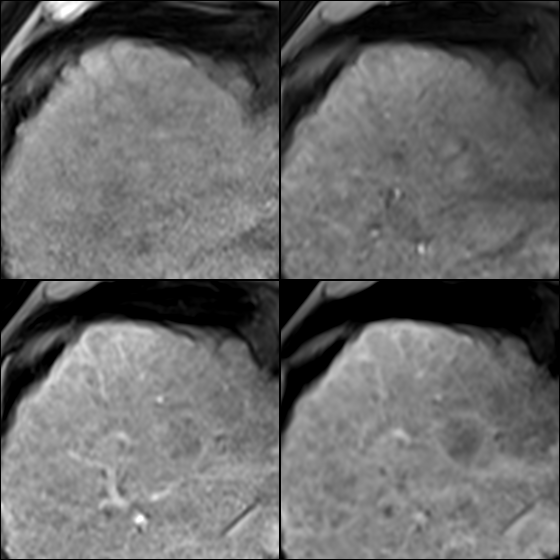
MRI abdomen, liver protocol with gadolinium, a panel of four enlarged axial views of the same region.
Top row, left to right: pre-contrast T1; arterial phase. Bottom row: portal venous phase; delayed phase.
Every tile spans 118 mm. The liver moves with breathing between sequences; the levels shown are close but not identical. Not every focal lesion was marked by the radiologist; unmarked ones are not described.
FINDINGS: A 31 mm mass in segment IV is seen. It is about isointense to the liver on pre-contrast T1. It is about isointense to the liver in the arterial phase. It washes out in the portal venous phase. It washes out in the delayed phase. An enhancing capsule was recorded for this lesion. Arterial phase hyperenhancement was recorded for this lesion but is not obvious on these views.
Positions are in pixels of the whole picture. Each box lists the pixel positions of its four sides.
On the delayed phase tile, the mass lies within left=442, top=420, right=492, bottom=467.
Impression: 31 mm segment IV mass. Further features on the exam: fat in the lesion. LI-RADS LR-5. Diagnosed as hepatocellular carcinoma on imaging.